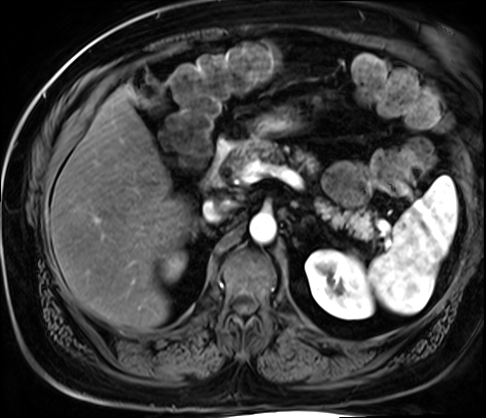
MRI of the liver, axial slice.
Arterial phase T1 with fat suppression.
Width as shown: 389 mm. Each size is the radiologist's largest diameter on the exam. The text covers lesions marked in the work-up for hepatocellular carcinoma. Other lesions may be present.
Conclusion: This patient had no HCC. Chronic liver disease without cirrhosis.
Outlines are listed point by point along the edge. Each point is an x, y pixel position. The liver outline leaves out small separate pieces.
The liver's border passes through (121, 88) (128, 93) (130, 108) (146, 129) (156, 158) (168, 177) (169, 194) (172, 197) (179, 198) (186, 202) (188, 206) (188, 214) (195, 226) (186, 236) (179, 240) (156, 265) (153, 275) (154, 280) (156, 287) (166, 304) (167, 316) (165, 319) (153, 324) (144, 324) (141, 322) (124, 321) (111, 318) (88, 305) (77, 294) (68, 281) (67, 275) (58, 257) (52, 227) (53, 205) (58, 185) (69, 163) (83, 143) (101, 110).